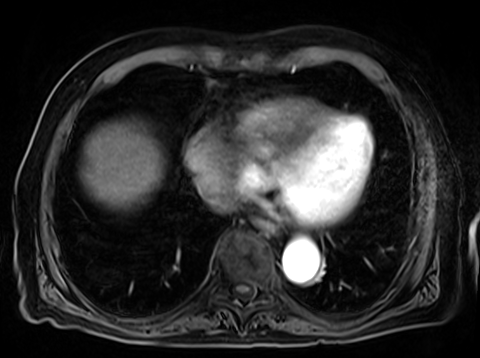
Hepatic MRI, T1 fat-sat after contrast, arterial phase, seven axial slices through the liver from superior to inferior.
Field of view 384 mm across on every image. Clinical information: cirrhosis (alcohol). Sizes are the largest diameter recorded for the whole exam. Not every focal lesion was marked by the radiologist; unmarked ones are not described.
Image 1
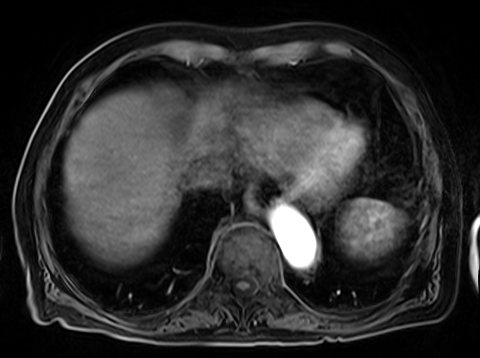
Image 2
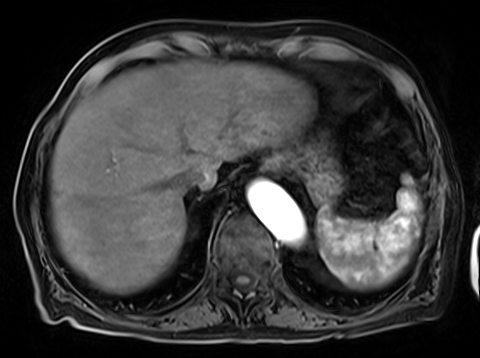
Image 3
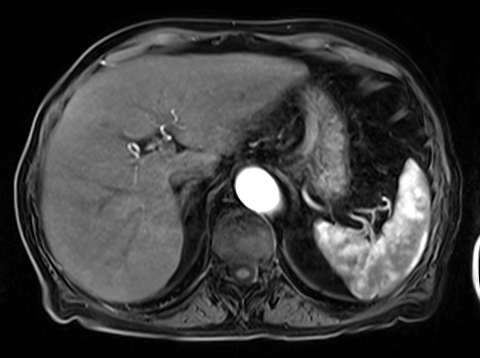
Image 4
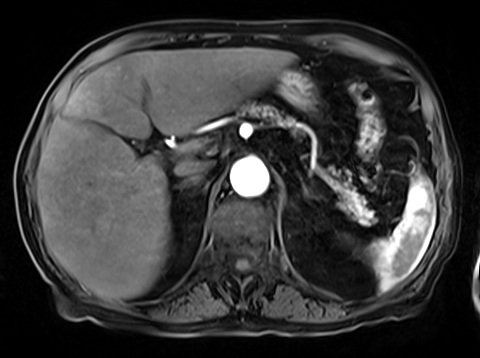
Image 5
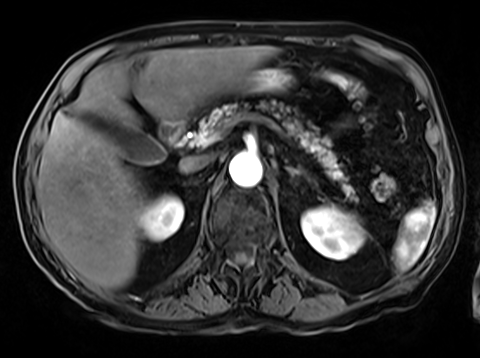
Image 6
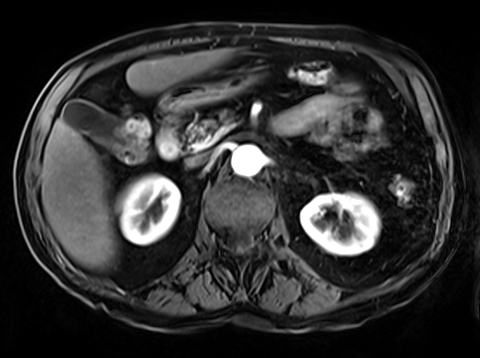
Image 7
IMPRESSION: No hepatocellular carcinoma was diagnosed in this patient.